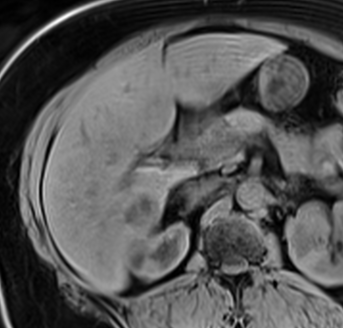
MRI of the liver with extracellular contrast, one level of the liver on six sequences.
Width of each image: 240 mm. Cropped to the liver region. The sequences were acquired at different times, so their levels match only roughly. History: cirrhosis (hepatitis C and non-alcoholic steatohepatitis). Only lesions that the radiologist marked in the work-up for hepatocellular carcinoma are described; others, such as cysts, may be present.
1. Unenhanced T1 fat-sat. A 30 mm segment VII lesion is darker than the liver on pre-contrast T1.
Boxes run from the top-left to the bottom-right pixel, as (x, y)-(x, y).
Bounding box of the lesion: (127, 199)-(161, 234).
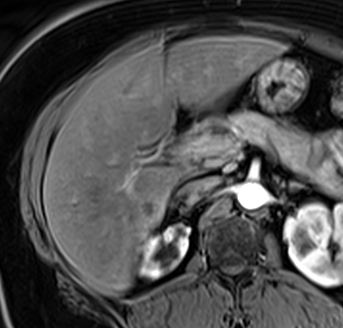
2. Arterial phase T1 with fat suppression. The lesion enhances more than the liver in the arterial phase. The lesion lies within (135, 193)-(165, 228).
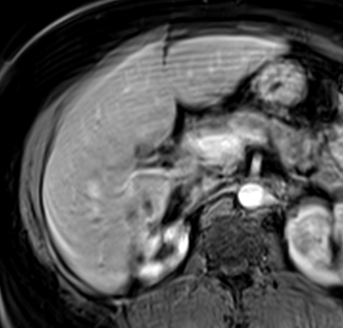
3. T1 fat-sat after contrast, portal venous phase. The lesion washes out in the portal venous phase and has no enhancing capsule. Position of the lesion: (125, 193)-(163, 230).
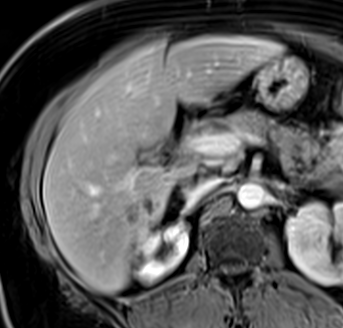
4. Delayed phase T1 with fat suppression. The lesion washes out in the delayed phase. Position of the lesion: (127, 197)-(161, 228).
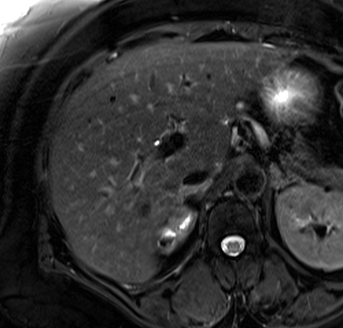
5. T2 fat-sat. The lesion has nearly the same signal as the liver on T2. Position of the lesion: (137, 190)-(169, 221).
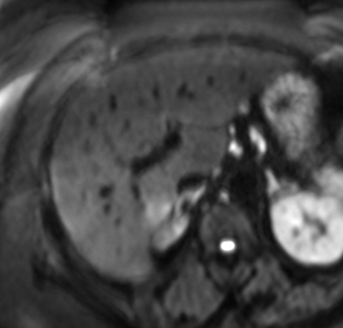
6. DWI at high b-value (b = 600). The lesion is brighter than the liver on high b-value diffusion. Position of the lesion: (148, 202)-(168, 224).
Major LI-RADS features recorded: arterial phase hyperenhancement and washout. Further features on the exam: fat in the lesion. LR-5 (definitely HCC). Biopsy: well differentiated hepatocellular carcinoma.